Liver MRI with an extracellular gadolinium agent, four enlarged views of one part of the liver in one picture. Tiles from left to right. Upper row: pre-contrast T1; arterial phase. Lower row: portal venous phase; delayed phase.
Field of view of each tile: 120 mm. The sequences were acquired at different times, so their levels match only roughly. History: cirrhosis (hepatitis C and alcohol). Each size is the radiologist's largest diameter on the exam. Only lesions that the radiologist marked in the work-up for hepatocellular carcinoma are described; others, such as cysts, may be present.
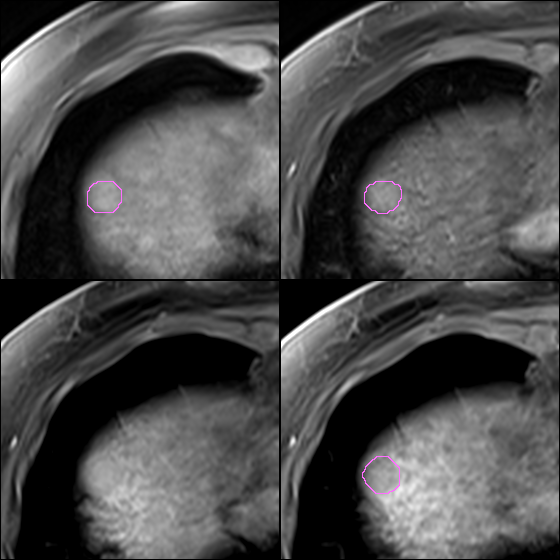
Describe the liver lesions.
This image shows a 16 mm segment VIII nodule. It is mildly hyperintense on pre-contrast T1. It is hyperintense in the arterial phase. It shows washout in the delayed phase and shows no capsule. It has no correlate in the portal venous phase.
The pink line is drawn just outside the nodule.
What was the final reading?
Nodule of 16 mm in segment VIII. Major LI-RADS features recorded: arterial phase hyperenhancement and washout. LI-RADS category LR-5 (definitely HCC). HCC by imaging criteria.